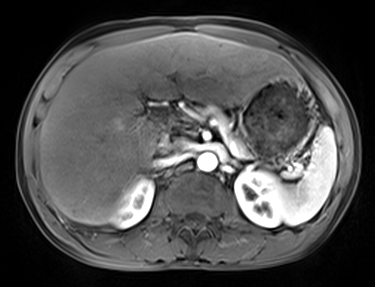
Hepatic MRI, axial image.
Fat-suppressed T1, arterial phase.
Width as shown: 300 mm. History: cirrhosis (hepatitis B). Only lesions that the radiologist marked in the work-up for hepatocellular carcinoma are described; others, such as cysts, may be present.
Reading: A 1.4 cm segment 5 observation is seen. It enhances more than the liver in the arterial phase.
IMPRESSION: Reading of the full exam: LR-5 (definitely HCC). Diagnosed as hepatocellular carcinoma on imaging.